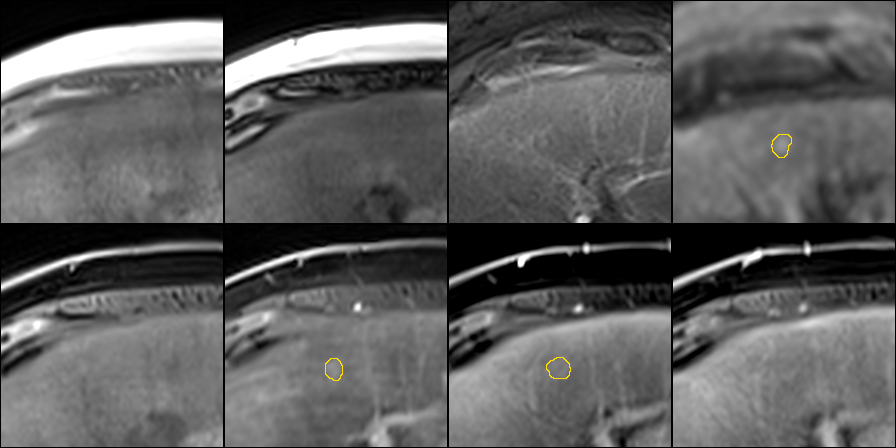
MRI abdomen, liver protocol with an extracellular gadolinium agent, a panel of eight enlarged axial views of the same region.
Top row, left to right: in-phase T1; opposed-phase T1; fat-suppressed T2; high-b DWI. Bottom row: pre-contrast T1; arterial phase; portal venous phase; delayed phase.
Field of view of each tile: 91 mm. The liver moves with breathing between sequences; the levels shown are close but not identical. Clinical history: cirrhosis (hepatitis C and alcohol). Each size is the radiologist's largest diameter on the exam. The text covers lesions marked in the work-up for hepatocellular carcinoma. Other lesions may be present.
A 9 mm segment 4 lesion is seen. It is brighter than the liver on high b-value diffusion. It is hyperenhancing in the arterial phase. It is about isointense to the liver in the portal venous phase and shows no capsule. It is not visible on T2, on pre-contrast T1 or in the delayed phase. The radiologist also recorded washout in the portal venous phase, which is at most subtle on these views.
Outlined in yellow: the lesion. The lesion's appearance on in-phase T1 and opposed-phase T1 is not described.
LR-4 (probably HCC). The radiologist's working diagnosis was a dysplastic nodule.